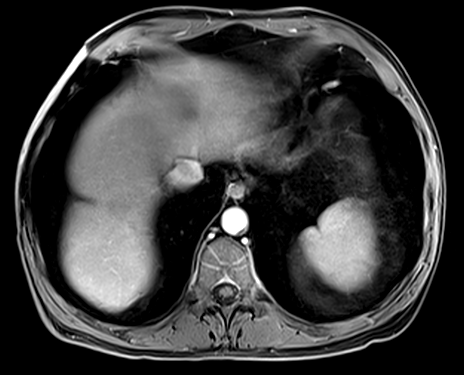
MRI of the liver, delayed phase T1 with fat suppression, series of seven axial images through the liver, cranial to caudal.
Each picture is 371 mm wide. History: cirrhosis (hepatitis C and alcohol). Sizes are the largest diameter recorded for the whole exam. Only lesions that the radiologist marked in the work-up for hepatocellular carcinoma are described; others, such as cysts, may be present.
(1/7)
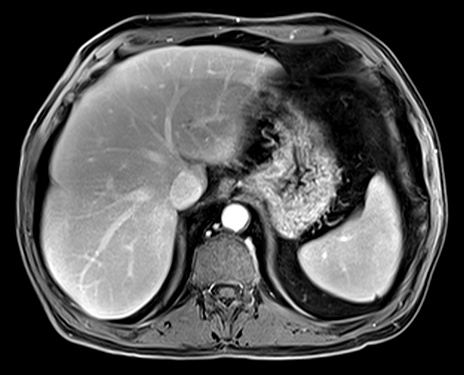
(2/7)
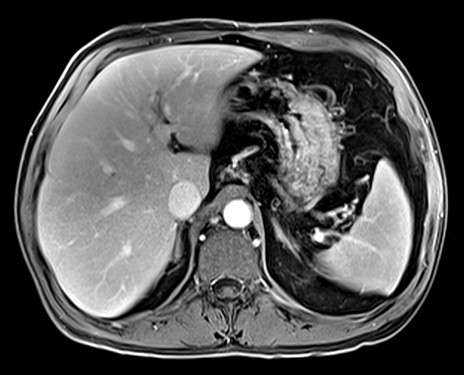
(3/7)
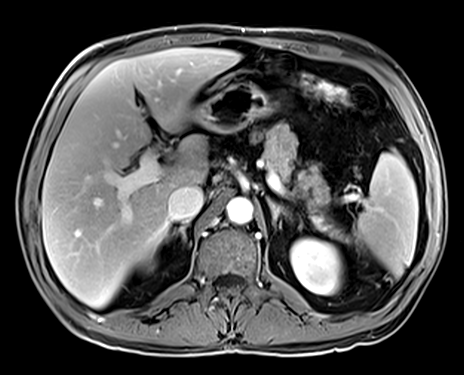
(4/7)
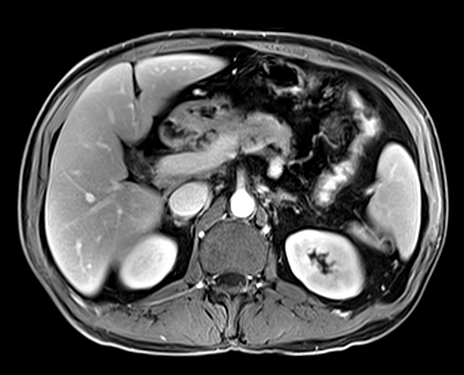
(5/7)
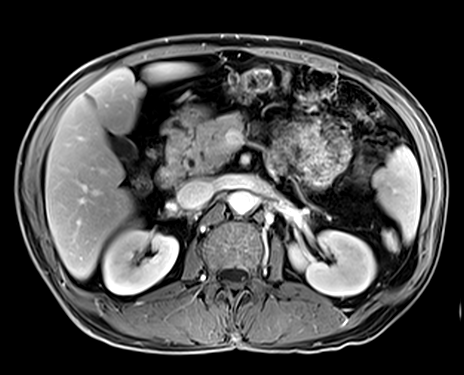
(6/7)
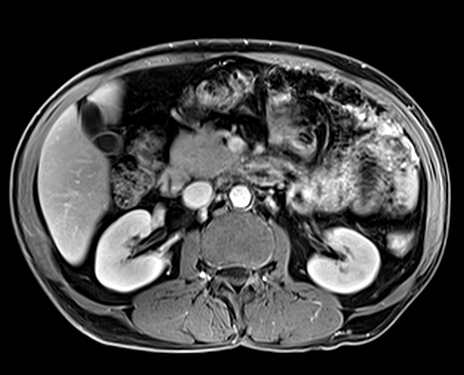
(7/7)
No hepatocellular carcinoma was diagnosed in this patient.